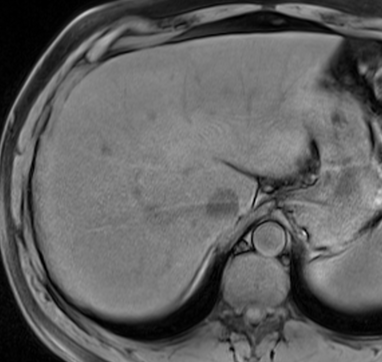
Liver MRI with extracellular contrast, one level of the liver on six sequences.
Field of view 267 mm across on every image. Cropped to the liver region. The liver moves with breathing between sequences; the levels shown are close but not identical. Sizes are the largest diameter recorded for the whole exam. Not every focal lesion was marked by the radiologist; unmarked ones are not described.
Image 1: Fat-suppressed T1 before contrast. A 22 mm observation in segment 8 is about isointense to the liver on pre-contrast T1.
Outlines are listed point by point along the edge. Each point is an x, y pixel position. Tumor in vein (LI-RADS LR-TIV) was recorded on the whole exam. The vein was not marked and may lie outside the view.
The outline of the observation in segment 8 runs through 91,136 102,139 102,147 98,157 89,154 85,150 84,140.
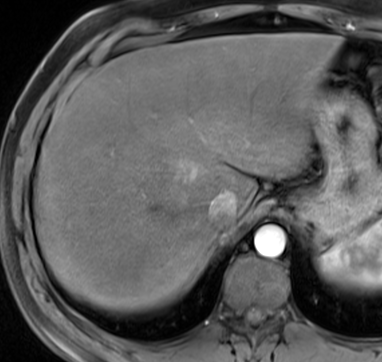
Image 2: Arterial phase T1 with fat suppression. The observation in segment 8 is not visible in the arterial phase.
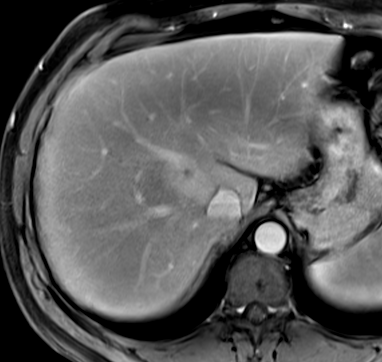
Image 3: T1 fat-sat after contrast, portal venous phase. The observation in segment 8 has no correlate in the portal venous phase.
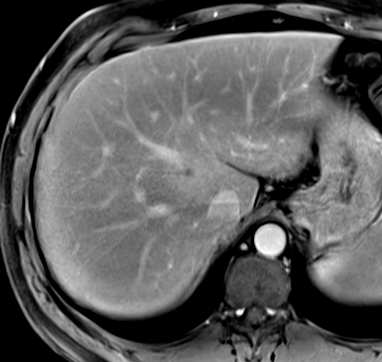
Image 4: Delayed phase T1 with fat suppression. The observation in segment 8 has no correlate in the delayed phase.
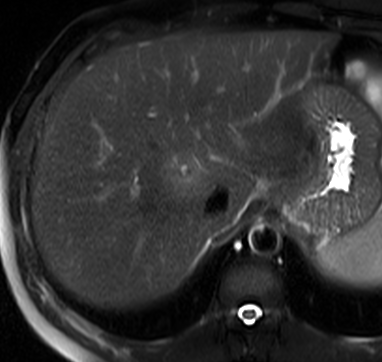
Image 5: T2 fat-sat. The observation in segment 8 is not visible on T2.
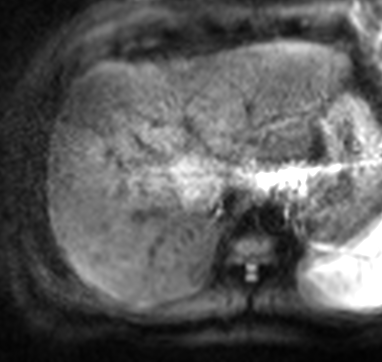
Image 6: DWI at high b-value (b = 600 s/mm²). The observation in segment 8 is not visible on high b-value diffusion.
{"findings": "It is cut away from its widest part on these views.", "impression": "22 mm segment 8 observation. LI-RADS category LR-3 (intermediate probability of malignancy). Biopsy showed a dysplastic nodule. Also in view: an observation of 70 mm in segment 1 (recorded as HCC)."}